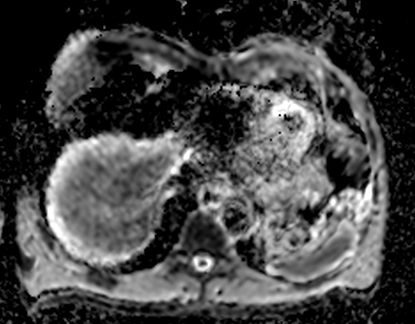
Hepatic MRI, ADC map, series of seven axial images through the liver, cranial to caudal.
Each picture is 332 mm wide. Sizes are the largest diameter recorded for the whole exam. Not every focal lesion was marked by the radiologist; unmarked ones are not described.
1.
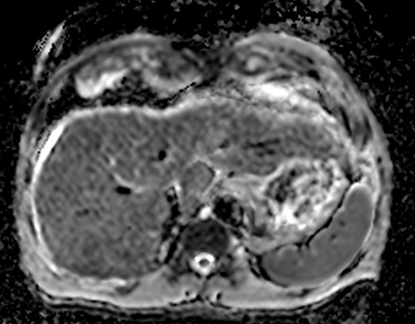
2.
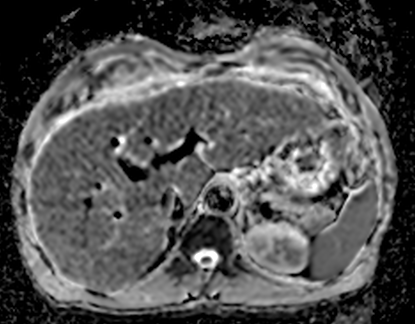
3.
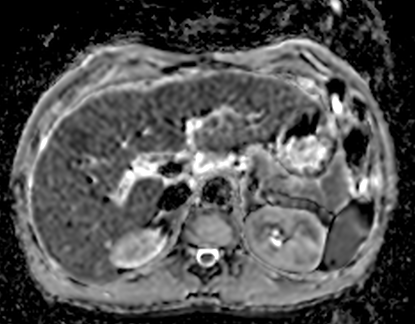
4. A 22 mm segment 5 lesion has a lower ADC than the liver.
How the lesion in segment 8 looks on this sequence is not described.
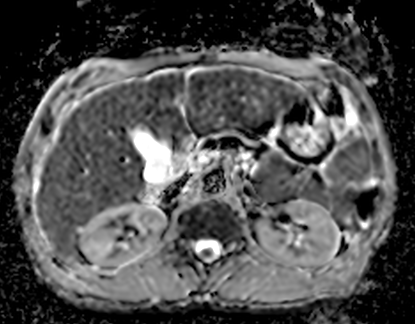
5.
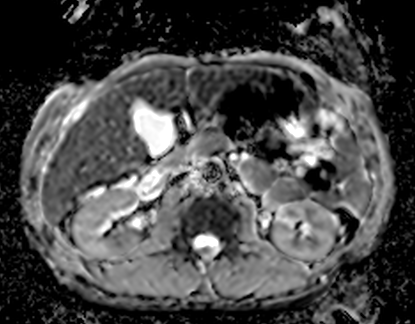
6.
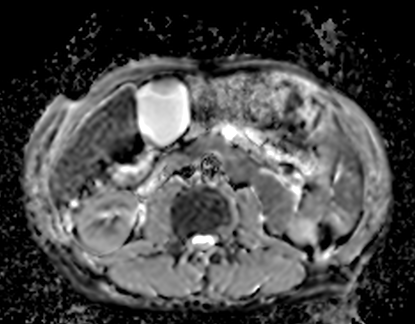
7.
Reading: The 11 mm lesion in segment 5 cannot be told from the liver on the ADC map.
Impression: Three lesions marked on this exam: lesion of 17 mm in segment 8, LR-5, HCC by imaging; lesion of 22 mm in segment 5, LR-5, biopsy-proven HCC; lesion of 11 mm in segment 5, LR-5, HCC by imaging. Multiple tumors, early stage by the Barcelona criteria. Known cirrhosis. The radiologist recorded mild cirrhotic distortion.